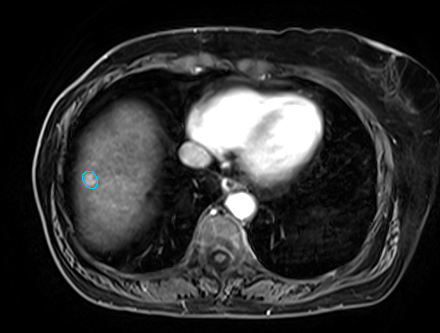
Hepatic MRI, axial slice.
Arterial phase T1 with fat suppression.
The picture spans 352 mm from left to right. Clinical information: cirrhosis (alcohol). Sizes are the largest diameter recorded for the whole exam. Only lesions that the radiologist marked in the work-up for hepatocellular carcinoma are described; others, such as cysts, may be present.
- Findings: Observation of 14 mm in segment 7. It shows arterial phase hyperenhancement.
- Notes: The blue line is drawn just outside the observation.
- Impression: Reading of the full exam: LI-RADS LR-5. Diagnosed as hepatocellular carcinoma on imaging.